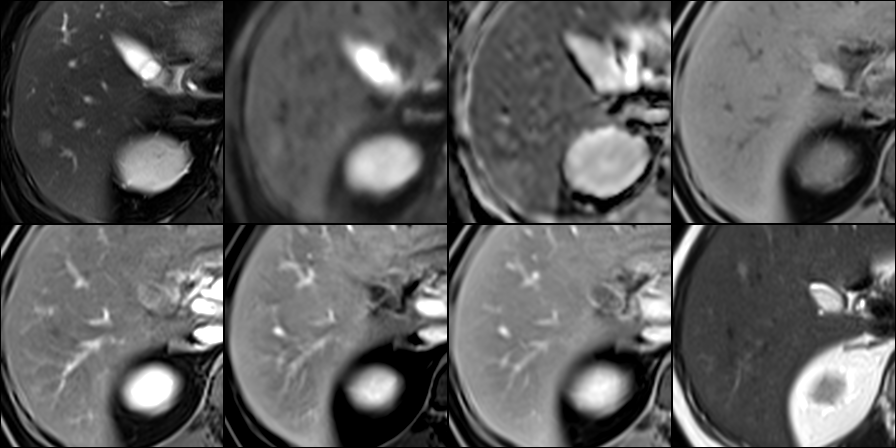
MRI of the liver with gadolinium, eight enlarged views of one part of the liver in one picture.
Tiles from left to right. Upper row: fat-suppressed T2; high-b DWI; ADC map; pre-contrast T1. Lower row: arterial phase; portal venous phase; delayed phase; T2 HASTE.
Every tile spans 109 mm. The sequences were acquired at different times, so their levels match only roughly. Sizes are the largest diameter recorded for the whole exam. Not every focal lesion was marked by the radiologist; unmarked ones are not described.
{"impression": "This patient had no HCC. No cirrhosis was recorded."}